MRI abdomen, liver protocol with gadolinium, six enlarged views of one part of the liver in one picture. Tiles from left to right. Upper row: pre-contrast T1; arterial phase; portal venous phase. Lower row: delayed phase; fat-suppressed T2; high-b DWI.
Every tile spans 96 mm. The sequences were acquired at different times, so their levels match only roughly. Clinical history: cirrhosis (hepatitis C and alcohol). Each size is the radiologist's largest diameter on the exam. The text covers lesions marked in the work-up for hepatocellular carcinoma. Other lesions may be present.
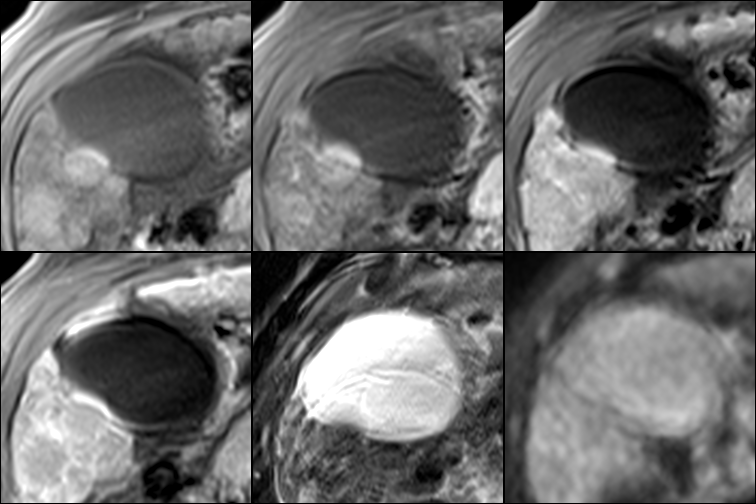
{"findings": "There is an 18 mm observation in segment 6. It has high signal on pre-contrast T1. It is hyperintense in the arterial phase. It shows subtle washout in the delayed phase. It is not visible in the portal venous phase or on high b-value diffusion.",
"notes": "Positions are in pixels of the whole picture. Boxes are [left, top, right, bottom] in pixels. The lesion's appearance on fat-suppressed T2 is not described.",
"position": "On the pre-contrast T1 tile, the 18 mm observation in segment 6 lies within [65, 147, 108, 185]. On the arterial phase tile, the 18 mm observation in segment 6 lies within [318, 145, 360, 189].", "impression": "18 mm segment 6 observation. LI-RADS category LR-5 (definitely HCC). HCC by imaging criteria. A further observation of 21 mm in segment 6 is also in view (LR-5, HCC by imaging)."}